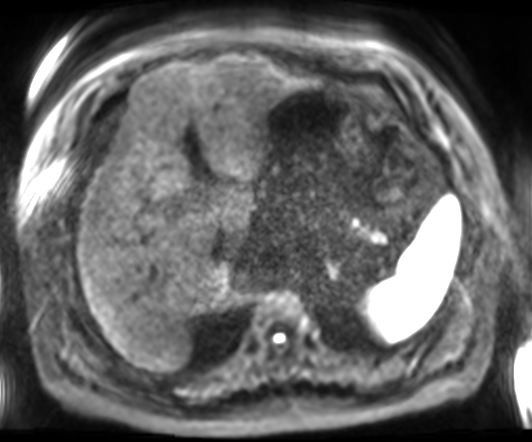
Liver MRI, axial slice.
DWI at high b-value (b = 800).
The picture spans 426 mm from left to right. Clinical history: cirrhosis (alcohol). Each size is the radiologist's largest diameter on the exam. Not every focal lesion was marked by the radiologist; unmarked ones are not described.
No hepatocellular carcinoma was diagnosed in this patient.